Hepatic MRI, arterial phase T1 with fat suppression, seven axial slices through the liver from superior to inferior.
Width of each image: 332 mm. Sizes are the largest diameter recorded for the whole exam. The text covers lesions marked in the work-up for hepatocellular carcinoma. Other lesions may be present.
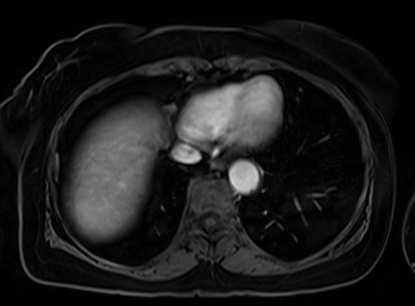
1.
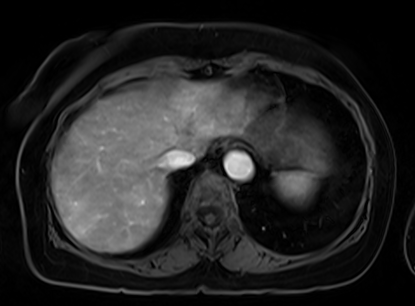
2.
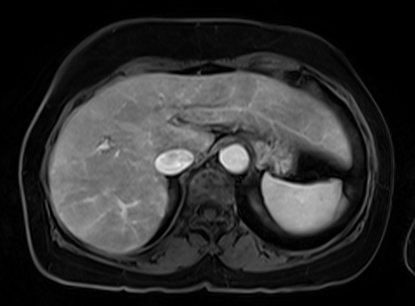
3.
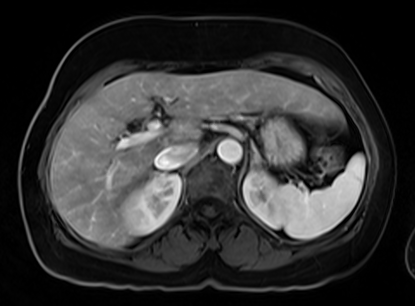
4.
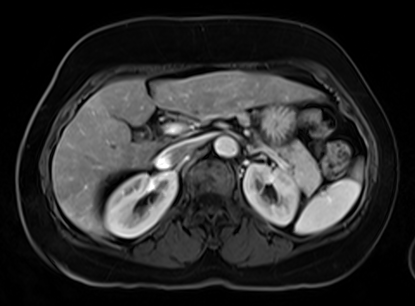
5.
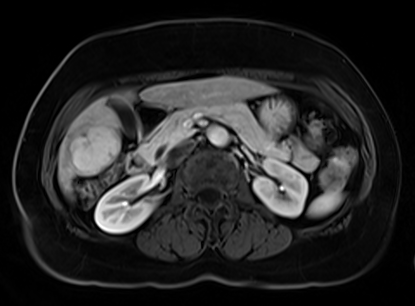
6. A 47 mm segment V observation is hyperenhancing in the arterial phase.
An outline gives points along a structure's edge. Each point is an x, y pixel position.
The outline of the observation runs through (86, 124) (109, 125) (118, 129) (120, 132) (119, 152) (116, 158) (110, 165) (93, 176) (80, 175) (74, 168) (72, 156) (70, 154) (71, 135) (77, 128).
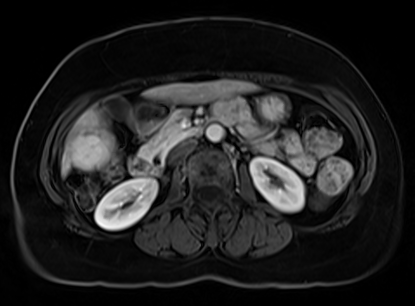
7. The observation is seen again. Outline of the observation: (90, 129) (104, 129) (113, 135) (113, 150) (107, 163) (103, 166) (94, 169) (85, 169) (76, 166) (70, 160) (70, 145) (76, 135).
One lesion marked on this exam: observation of 47 mm in segment V, LR-5, biopsy-proven HCC. Single tumor, early stage by the Barcelona criteria. Background: cirrhosis. Background liver as recorded for the exam: mild cirrhotic distortion.